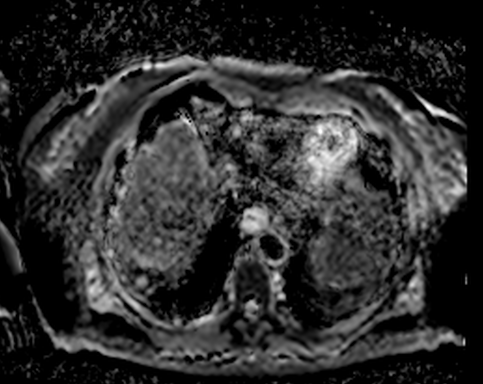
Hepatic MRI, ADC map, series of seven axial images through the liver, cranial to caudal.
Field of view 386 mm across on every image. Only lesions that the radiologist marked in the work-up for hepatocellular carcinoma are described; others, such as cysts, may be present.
Image 1
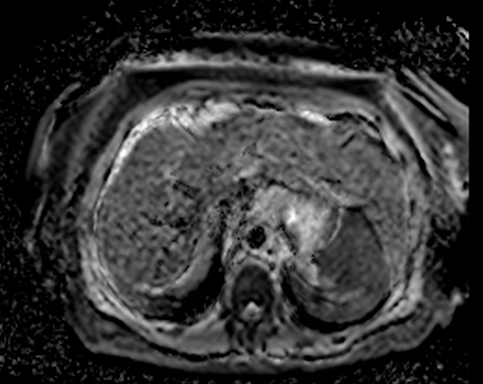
Image 2
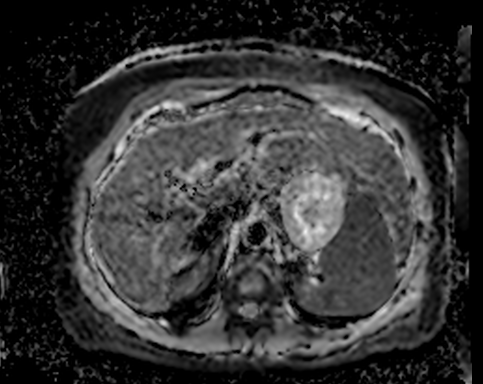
Image 3
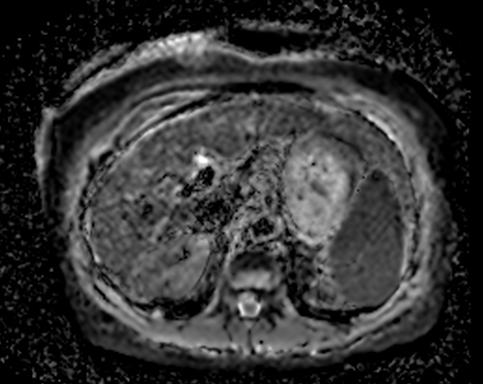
Image 4: A 44 mm segment 4 lesion is dark on the ADC map.
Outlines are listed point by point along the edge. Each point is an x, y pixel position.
Outline of the lesion in segment 4: 221,120 225,122 234,122 238,126 244,149 242,153 236,157 219,155 210,147 210,143 213,140 213,125.
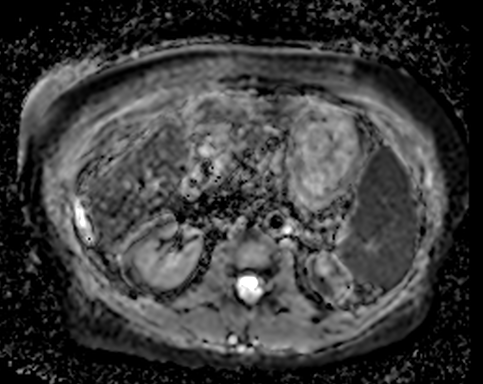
Image 5
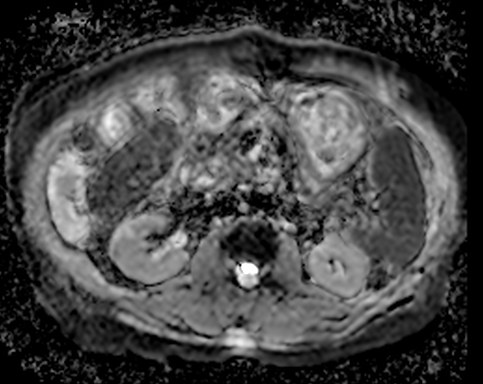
Image 6
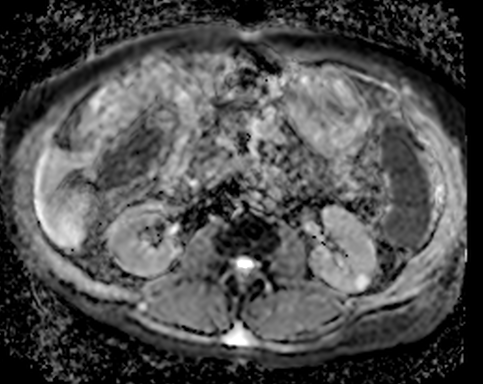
Image 7
Description: The 12 mm lesion in segment 7 cannot be told from the liver on the ADC map.
Conclusion: Two lesions marked on this exam: 44 mm segment 4 lesion, LR-5, HCC by imaging; 12 mm segment 7 lesion, LR-4, presumed dysplastic nodule. Recorded pattern: single tumor; Barcelona criteria: early stage. Background: cirrhosis. The radiologist recorded moderate cirrhotic distortion and varices as a sign of portal hypertension.